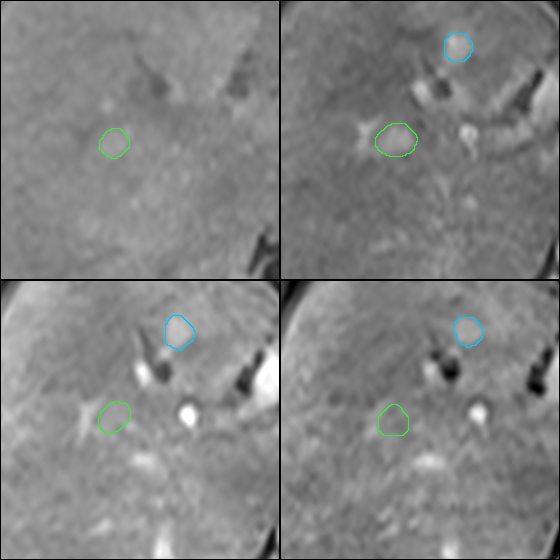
MRI abdomen, liver protocol with gadolinium, a panel of four enlarged axial views of the same region.
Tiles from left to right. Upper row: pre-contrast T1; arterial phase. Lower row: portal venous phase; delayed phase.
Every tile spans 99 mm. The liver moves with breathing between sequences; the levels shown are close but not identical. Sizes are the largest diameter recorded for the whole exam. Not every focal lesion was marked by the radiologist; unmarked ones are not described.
Description: This image shows a 1.4 cm lesion in segment 5. It is brighter than the liver on pre-contrast T1. It is hyperenhancing in the arterial phase. It is about isointense to the liver in the portal venous phase. It has nearly the same signal as the liver in the delayed phase and is bordered by an enhancing capsule. Washout was recorded for this lesion and is subtle at most on these views.
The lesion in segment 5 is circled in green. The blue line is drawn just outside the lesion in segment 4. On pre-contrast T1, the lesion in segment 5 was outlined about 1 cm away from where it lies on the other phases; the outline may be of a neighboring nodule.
Conclusion: 1.4 cm segment 5 lesion. Major LI-RADS features recorded: arterial phase hyperenhancement, washout and an enhancing capsule. LI-RADS category LR-5 (definitely HCC). HCC by imaging criteria. Another marked finding is a 1.5 cm segment 4 lesion (LR-4, presumed dysplastic nodule).